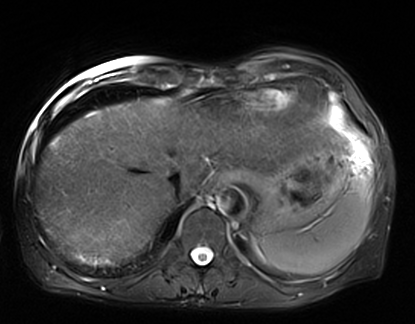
MRI abdomen, liver protocol, axial slice.
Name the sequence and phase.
T2 fat-sat.
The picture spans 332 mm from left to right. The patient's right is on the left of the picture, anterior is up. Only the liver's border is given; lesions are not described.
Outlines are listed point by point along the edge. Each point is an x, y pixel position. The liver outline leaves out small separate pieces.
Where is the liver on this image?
The liver's border passes through (156, 98) (172, 100) (181, 108) (198, 112) (207, 117) (226, 118) (228, 120) (312, 121) (318, 126) (333, 132) (343, 145) (349, 149) (308, 149) (294, 163) (274, 172) (258, 171) (241, 165) (224, 166) (205, 177) (196, 188) (195, 192) (183, 201) (179, 198) (181, 174) (178, 171) (174, 172) (168, 176) (169, 183) (174, 188) (174, 206) (172, 210) (163, 217) (157, 225) (151, 239) (137, 254) (113, 265) (85, 265) (63, 257) (50, 242) (42, 230) (38, 220) (39, 173) (47, 150) (53, 141) (76, 120) (92, 111) (97, 111) (101, 108) (106, 108) (117, 103) (129, 102) (132, 100) (152, 100).